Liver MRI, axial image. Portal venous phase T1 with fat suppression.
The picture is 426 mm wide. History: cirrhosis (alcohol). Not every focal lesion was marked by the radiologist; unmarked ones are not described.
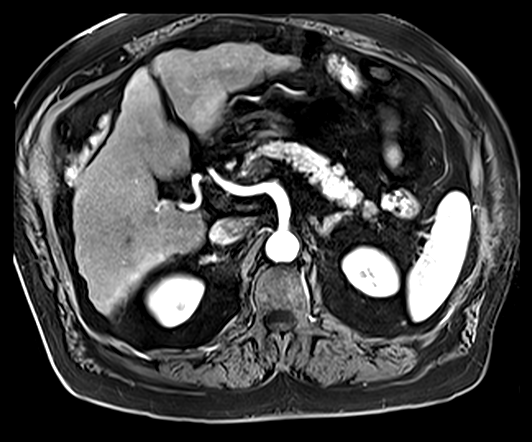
Summary: No HCC was found on this exam.